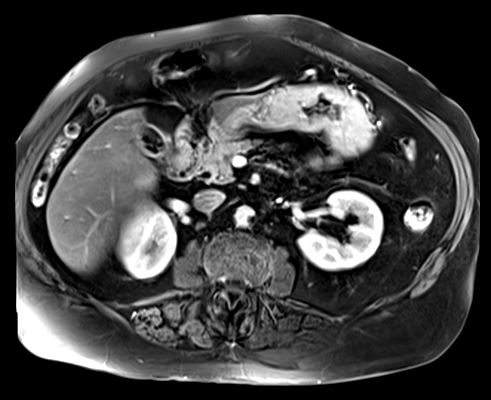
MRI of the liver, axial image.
Fat-suppressed T1, portal venous phase.
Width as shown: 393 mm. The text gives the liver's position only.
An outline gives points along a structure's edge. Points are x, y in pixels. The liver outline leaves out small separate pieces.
The liver's border passes through 139,109 144,110 143,118 141,120 141,148 143,153 152,163 158,177 156,189 149,197 139,198 119,218 104,264 93,275 80,276 71,270 70,266 67,264 64,257 47,234 47,190 56,177 56,174 85,139 113,118 124,112 137,111.